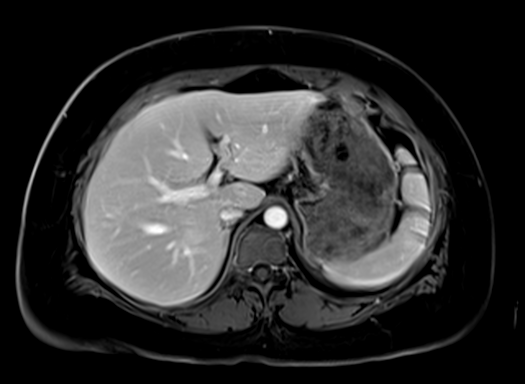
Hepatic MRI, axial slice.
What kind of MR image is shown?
Portal venous phase T1 with fat suppression.
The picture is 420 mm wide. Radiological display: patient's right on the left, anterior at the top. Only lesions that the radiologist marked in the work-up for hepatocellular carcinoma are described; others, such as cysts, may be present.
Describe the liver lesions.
A 2.1 cm nodule in segment VII is seen. It has nearly the same signal as the liver in the portal venous phase and shows no capsule. It is cut away from its widest part here. The radiologist also recorded washout in the portal venous phase, which is at most subtle on this image.
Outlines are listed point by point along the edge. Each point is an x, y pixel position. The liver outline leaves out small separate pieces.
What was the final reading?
Reading of the full exam: LR-5 (definitely HCC). Tissue diagnosis: well differentiated HCC.
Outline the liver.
Liver outline: 299,89 316,89 319,92 316,107 304,125 291,155 276,170 271,171 261,183 255,183 255,180 245,181 247,184 258,185 265,191 265,204 262,207 254,207 242,212 232,220 217,280 209,294 194,303 171,306 169,304 146,303 128,296 113,286 85,243 85,203 90,175 100,156 131,116 164,97 184,92 237,94 252,90.